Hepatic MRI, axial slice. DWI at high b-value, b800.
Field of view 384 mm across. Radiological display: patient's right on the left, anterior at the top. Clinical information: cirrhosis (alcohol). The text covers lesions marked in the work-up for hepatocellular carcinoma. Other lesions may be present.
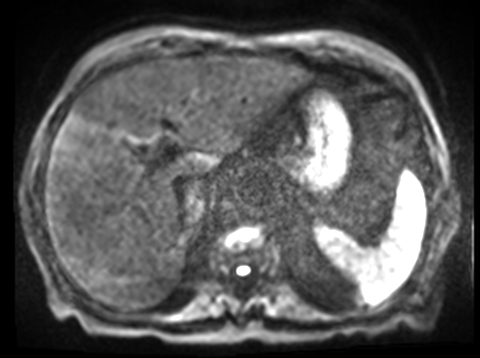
No HCC was found on this exam.